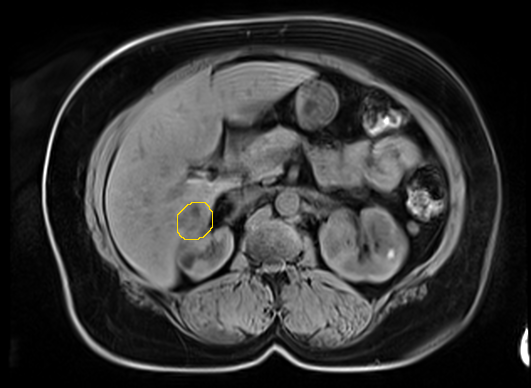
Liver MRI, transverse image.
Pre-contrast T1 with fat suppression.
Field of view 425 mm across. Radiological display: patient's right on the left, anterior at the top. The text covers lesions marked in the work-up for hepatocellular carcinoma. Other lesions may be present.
Reading: A mass of 30 mm in segment 7 is seen. It is hypointense on pre-contrast T1.
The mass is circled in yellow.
Conclusion: Reading of the full exam: LI-RADS category LR-5 (definitely HCC). Biopsy: well differentiated hepatocellular carcinoma.